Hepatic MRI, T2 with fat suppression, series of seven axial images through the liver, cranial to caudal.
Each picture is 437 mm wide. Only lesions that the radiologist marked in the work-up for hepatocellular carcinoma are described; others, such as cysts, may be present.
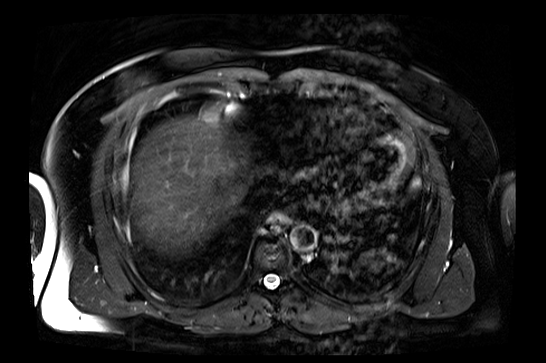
(1/7)
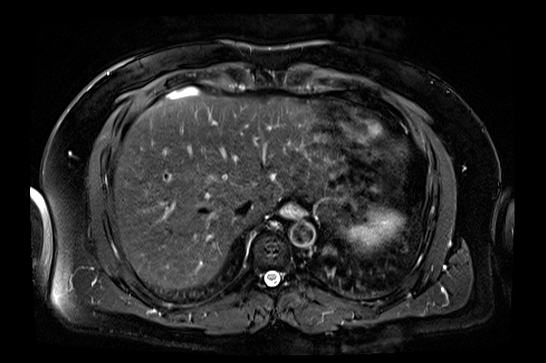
(2/7)
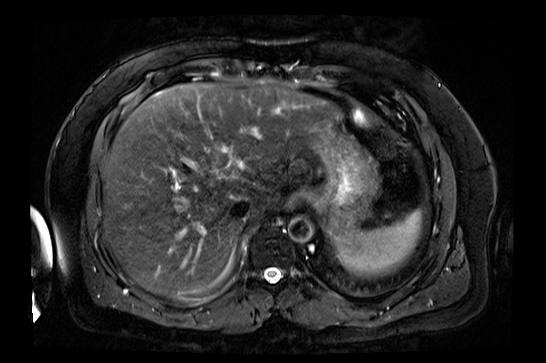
(3/7)
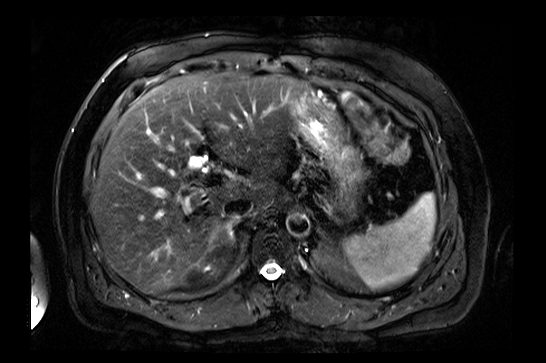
(4/7)
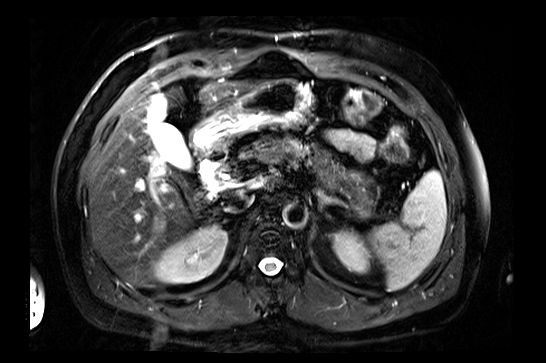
(5/7)
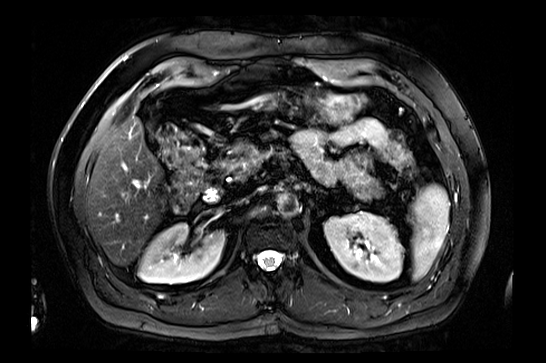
(6/7)
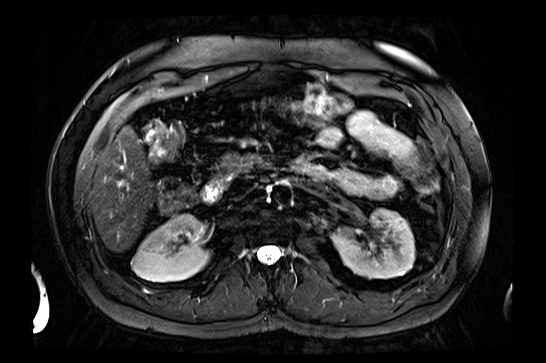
(7/7)
This patient had no HCC. Background: cirrhosis.